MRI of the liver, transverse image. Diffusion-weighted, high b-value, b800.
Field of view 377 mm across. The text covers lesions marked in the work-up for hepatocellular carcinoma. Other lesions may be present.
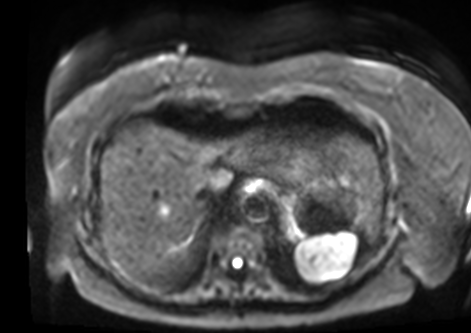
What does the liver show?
Lesion of 16 mm in segment VIII. It is hyperintense on high b-value diffusion. This slice passes off its center.
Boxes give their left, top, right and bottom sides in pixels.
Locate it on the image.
The lesion lies within left=160, top=205, right=168, bottom=216.
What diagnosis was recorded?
Recorded as hepatocellular carcinoma.